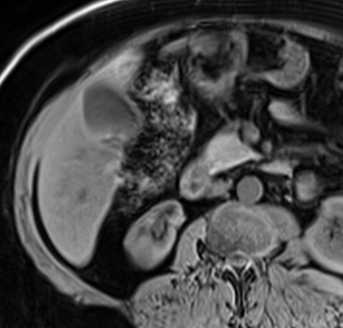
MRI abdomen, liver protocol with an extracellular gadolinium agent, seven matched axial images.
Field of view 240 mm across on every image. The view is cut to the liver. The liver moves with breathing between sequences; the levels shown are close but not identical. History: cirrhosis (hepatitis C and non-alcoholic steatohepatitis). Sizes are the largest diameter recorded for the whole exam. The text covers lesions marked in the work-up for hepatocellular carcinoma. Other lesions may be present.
1. Pre-contrast T1 with fat suppression. An 18 mm segment 5 nodule is darker than the liver on pre-contrast T1.
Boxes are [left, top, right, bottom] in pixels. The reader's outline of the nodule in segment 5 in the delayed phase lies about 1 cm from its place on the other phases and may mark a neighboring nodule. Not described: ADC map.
The nodule lies within [100, 152, 117, 167].
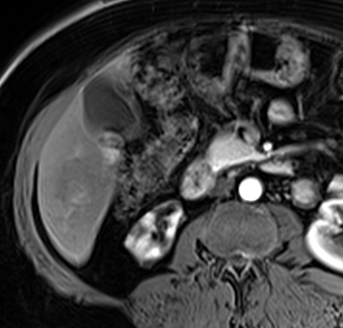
2. T1 fat-sat after contrast, arterial phase. The nodule shows arterial phase hyperenhancement. Bounding box of the nodule: [102, 149, 119, 165].
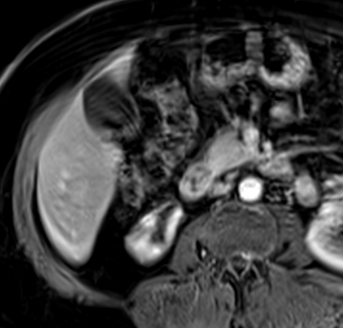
3. T1 fat-sat after contrast, portal venous phase. The nodule stays brighter than the liver in the portal venous phase (no washout) and has no enhancing capsule. The nodule lies within [104, 152, 119, 165].
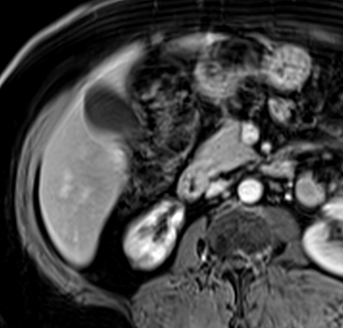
4. T1 fat-sat after contrast, delayed phase. The nodule is brighter than the liver in the delayed phase. Bounding box of the nodule: [112, 151, 122, 161].
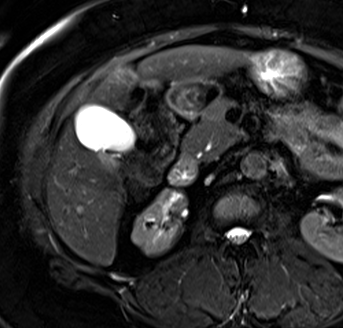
5. T2 fat-sat. The nodule is mildly hyperintense on T2. Bounding box of the nodule: [99, 153, 118, 169].
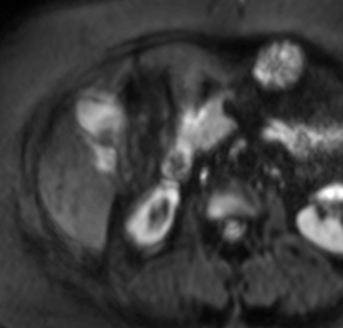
6. DWI at high b-value, b600. The nodule is hyperintense on high b-value diffusion. Bounding box of the nodule: [98, 150, 116, 170].
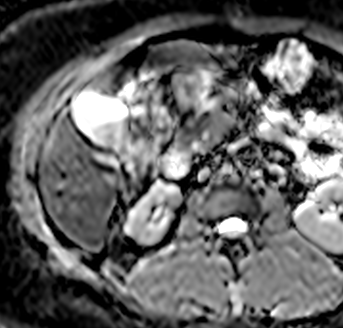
7. ADC map.
These views pass off its widest part. Major features: arterial phase hyperenhancement and washout. LR-5 (definitely HCC). HCC by imaging criteria.